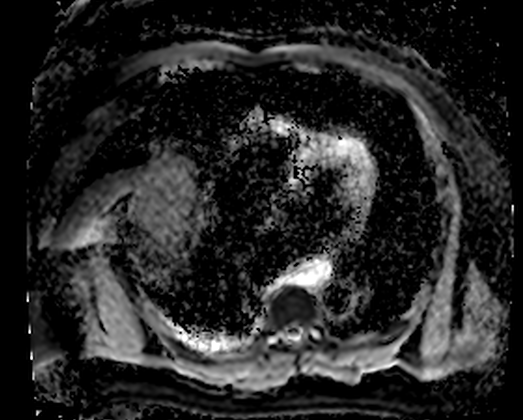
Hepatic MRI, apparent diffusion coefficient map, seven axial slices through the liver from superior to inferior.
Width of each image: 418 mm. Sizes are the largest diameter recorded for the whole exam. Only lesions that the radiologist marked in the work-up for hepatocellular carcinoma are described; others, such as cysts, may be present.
Image 1
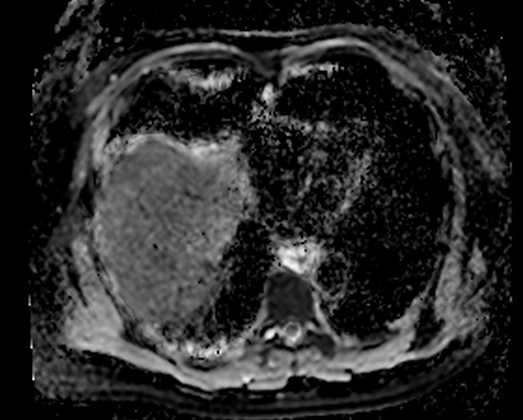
Image 2
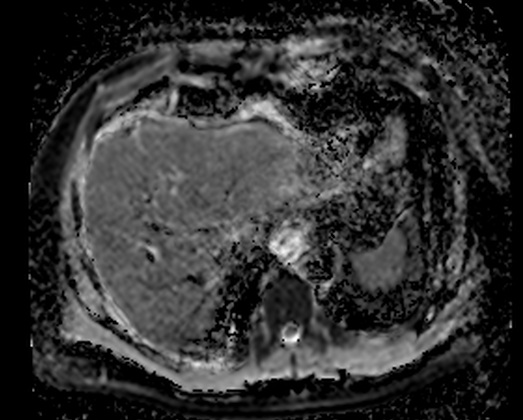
Image 3
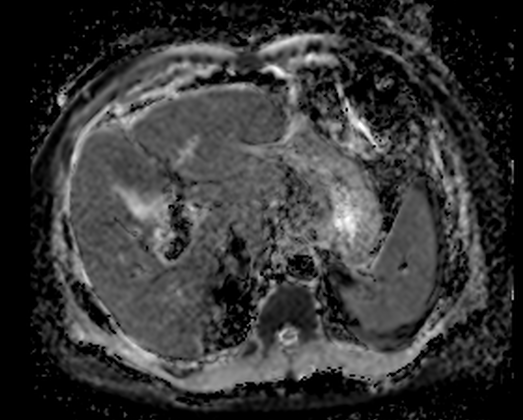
Image 4: A 32 mm lesion in segment IV is dark on the ADC map.
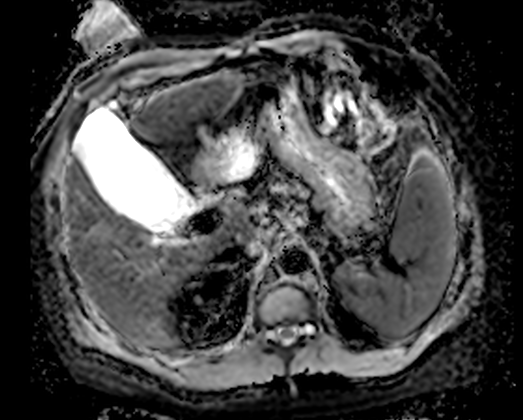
Image 5
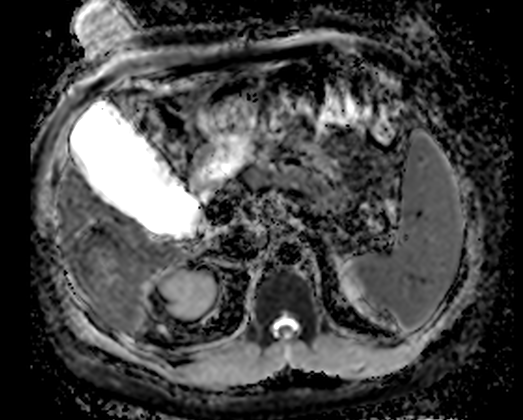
Image 6
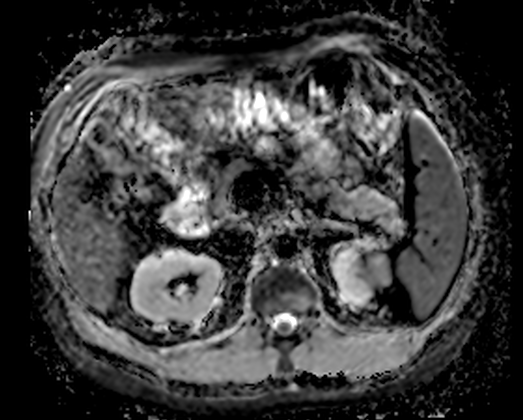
Image 7
- Findings: The lesion of 18 mm in segment V cannot be told from the liver on the ADC map. The lesion in segment II has no correlate on the ADC map. The 26 mm segment VIII lesion has no correlate on the ADC map. The 21 mm lesion in segment VI is not visible on the ADC map.
- Impression: Marked on the whole exam (five): 26 mm segment VIII lesion, LR-3, presumed dysplastic nodule; lesion of 18 mm in segment V, LR-4, presumed dysplastic nodule; lesion of 32 mm in segment IV, LR-5, HCC by imaging; segment II lesion, LR-4, presumed dysplastic nodule; 21 mm lesion in segment VI, LR-3, presumed dysplastic nodule. Single tumor, early stage by the Barcelona criteria. The liver is cirrhotic. Background liver as recorded for the exam: moderate cirrhotic distortion and varices as a sign of portal hypertension.